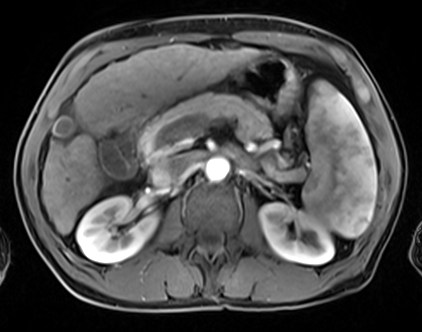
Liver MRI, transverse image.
Fat-suppressed T1, arterial phase.
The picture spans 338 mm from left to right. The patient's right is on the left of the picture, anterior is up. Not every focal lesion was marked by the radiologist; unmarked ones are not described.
FINDINGS: An observation of 29 mm in segment V is seen. It is hyperintense in the arterial phase.
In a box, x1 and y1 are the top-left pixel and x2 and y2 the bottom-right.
The observation lies within x1=70 y1=136 x2=96 y2=163.
IMPRESSION: On the whole exam it was read as LR-5, definitely HCC. Biopsy showed well differentiated hepatocellular carcinoma.